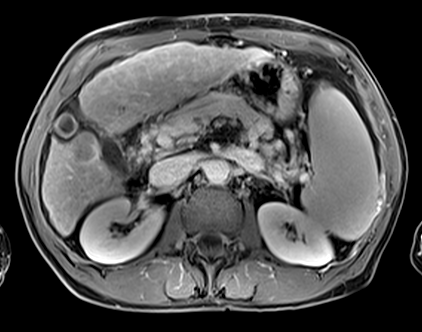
MRI abdomen, liver protocol, axial image.
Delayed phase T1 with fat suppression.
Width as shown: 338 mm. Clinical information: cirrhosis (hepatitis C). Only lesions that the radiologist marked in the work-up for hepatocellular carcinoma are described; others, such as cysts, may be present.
There is a 29 mm lesion in segment 5. It washes out in the delayed phase. The radiologist also recorded an enhancing capsule in the delayed phase.
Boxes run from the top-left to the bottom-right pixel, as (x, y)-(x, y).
Bounding box of the lesion: (69, 133)-(96, 162). On the whole exam it was read as LI-RADS category LR-5 (definitely HCC). Biopsy showed well differentiated hepatocellular carcinoma.